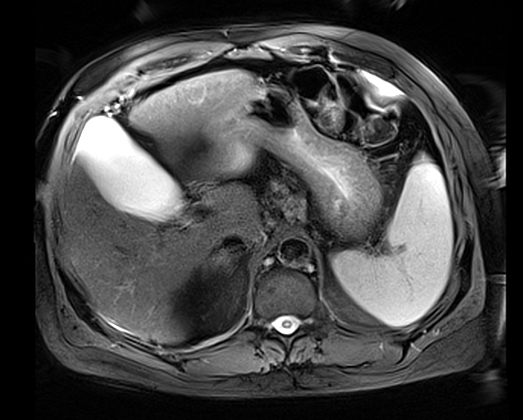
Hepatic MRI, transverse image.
T2 with fat suppression.
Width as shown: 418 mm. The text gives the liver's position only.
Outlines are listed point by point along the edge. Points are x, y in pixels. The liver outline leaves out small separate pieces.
The outline of the liver runs through 77,163 79,163 84,169 89,182 98,197 108,207 120,214 126,220 143,220 147,223 156,224 159,227 169,230 189,229 197,224 213,209 206,199 208,195 219,192 232,185 244,186 248,190 260,223 260,236 252,245 239,235 228,235 223,237 213,245 191,270 179,294 179,319 187,335 184,340 180,342 170,342 136,333 130,328 115,321 99,308 93,294 84,282 73,262 69,246 67,244 67,194 69,192 70,181. A separate part of the liver in this plane: 225,70 241,70 248,73 252,77 251,90 229,112 217,121 209,124 199,134 199,141 203,148 202,163 195,173 183,179 175,174 163,162 162,155 160,153 159,138 151,130 142,129 131,124 131,115 148,98 157,95 166,89 176,86 191,78 223,72.